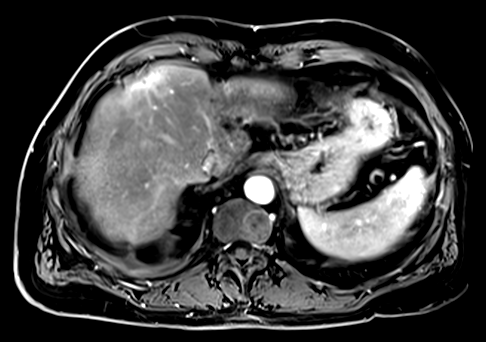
MRI abdomen, liver protocol, axial image.
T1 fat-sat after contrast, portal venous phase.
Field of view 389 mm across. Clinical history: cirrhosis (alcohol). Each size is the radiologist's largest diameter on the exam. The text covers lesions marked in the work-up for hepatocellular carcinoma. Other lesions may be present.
IMPRESSION: This patient had no HCC.